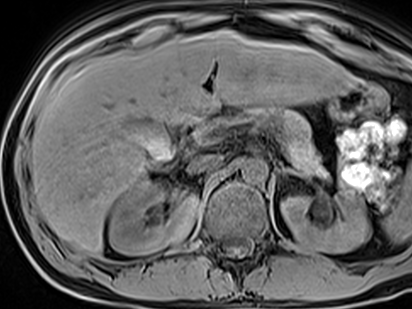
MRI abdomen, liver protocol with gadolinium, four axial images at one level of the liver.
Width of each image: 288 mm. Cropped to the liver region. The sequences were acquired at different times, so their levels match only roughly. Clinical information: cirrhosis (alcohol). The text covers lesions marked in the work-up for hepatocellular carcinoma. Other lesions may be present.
Image 1 of 4: Fat-suppressed T1 before contrast.
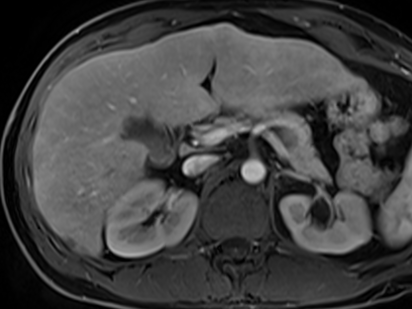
Image 2 of 4: Fat-suppressed T1, early after contrast.
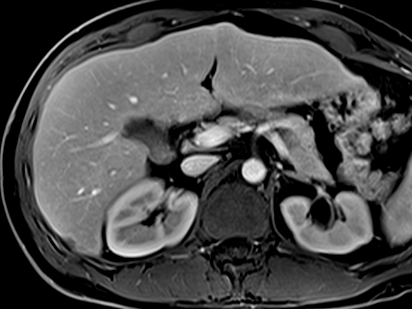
Image 3 of 4: Portal venous phase T1 with fat suppression.
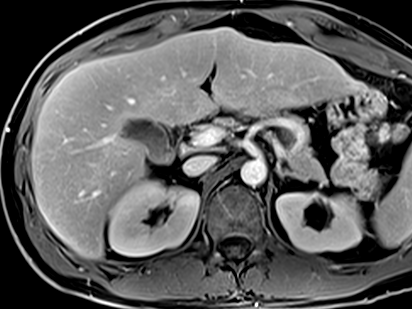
Image 4 of 4: Fat-suppressed T1, delayed phase.
IMPRESSION: No HCC was found on this exam.